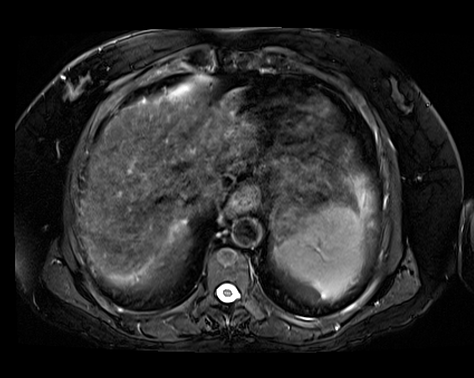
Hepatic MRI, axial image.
T2 with fat suppression.
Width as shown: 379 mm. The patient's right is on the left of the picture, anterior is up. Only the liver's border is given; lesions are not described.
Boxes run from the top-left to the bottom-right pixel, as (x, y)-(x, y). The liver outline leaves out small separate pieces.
Bounding box of the liver: (89, 96)-(256, 270).